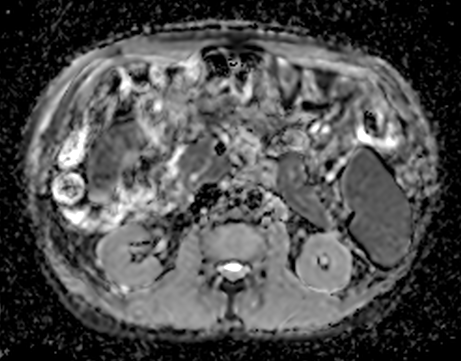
MRI abdomen, liver protocol, axial slice.
ADC map.
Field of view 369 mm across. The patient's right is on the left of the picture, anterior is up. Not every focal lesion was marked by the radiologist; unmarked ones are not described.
FINDINGS: 23 mm segment 6 lesion. It is visible on the ADC map.
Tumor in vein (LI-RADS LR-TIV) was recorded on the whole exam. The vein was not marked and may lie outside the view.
IMPRESSION: Recorded diagnosis: HCC.